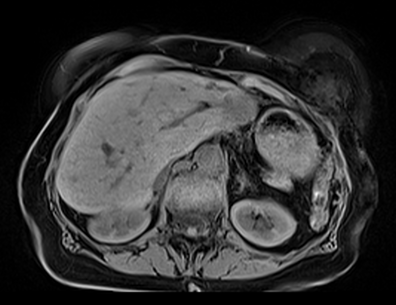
MRI of the liver, transverse image.
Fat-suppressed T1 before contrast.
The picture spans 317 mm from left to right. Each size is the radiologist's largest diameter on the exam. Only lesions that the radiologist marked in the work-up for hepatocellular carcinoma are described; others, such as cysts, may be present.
Reading: There is a 32 mm mass in the liver. It is hypointense on pre-contrast T1.
IMPRESSION: Reading of the full exam: LR-5 (definitely HCC). Biopsy: moderately differentiated hepatocellular carcinoma.